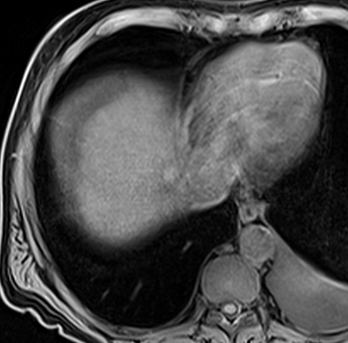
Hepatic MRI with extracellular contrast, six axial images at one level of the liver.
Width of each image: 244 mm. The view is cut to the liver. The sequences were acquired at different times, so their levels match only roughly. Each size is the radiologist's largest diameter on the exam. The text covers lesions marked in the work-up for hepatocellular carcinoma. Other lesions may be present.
(1/6) Unenhanced T1 fat-sat. An observation of 16 mm in segment 8 is hyperintense on pre-contrast T1.
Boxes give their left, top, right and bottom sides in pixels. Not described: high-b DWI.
Bounding box of the observation: left=164, top=169, right=176, bottom=180.
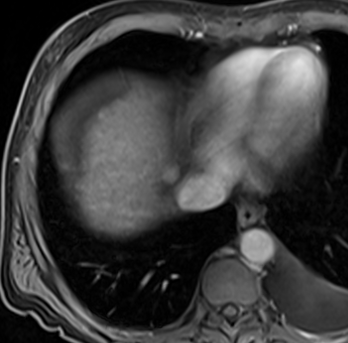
(2/6) T1 fat-sat after contrast, arterial phase. The observation is hyperintense in the arterial phase. The observation lies within left=164, top=167, right=177, bottom=182.
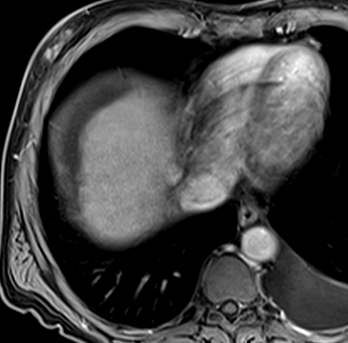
(3/6) Portal venous phase T1 with fat suppression. The observation is brighter than the liver in the portal venous phase. The observation lies within left=167, top=167, right=180, bottom=183.
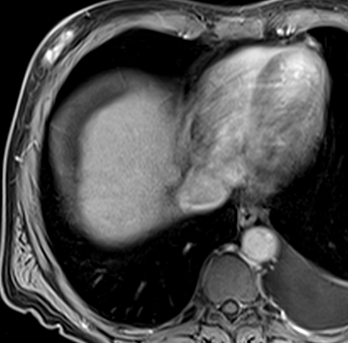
(4/6) Delayed phase T1 with fat suppression. The observation is darker than the liver in the delayed phase (washout). The observation lies within left=169, top=166, right=180, bottom=180.
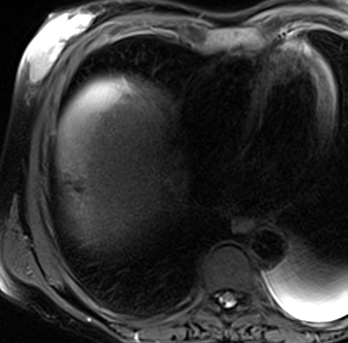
(5/6) Fat-suppressed T2. The observation is not visible on T2.
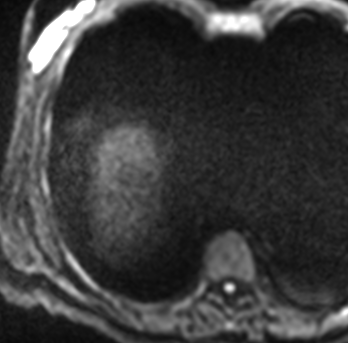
(6/6) Diffusion-weighted, high b-value (b = 800).
- Findings: An enhancing capsule was recorded for this lesion.
- Impression: Observation of 16 mm in segment 8. LR-5 (definitely HCC). HCC by imaging criteria.